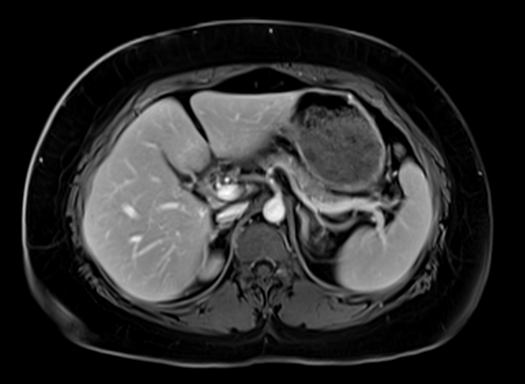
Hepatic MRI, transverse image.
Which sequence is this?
T1 fat-sat after contrast, delayed phase.
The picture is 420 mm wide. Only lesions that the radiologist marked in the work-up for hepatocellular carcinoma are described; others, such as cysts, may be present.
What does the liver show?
This image shows a 1.4 cm segment V lesion. It remains hyperintense to the liver in the delayed phase without washout and shows no capsule.
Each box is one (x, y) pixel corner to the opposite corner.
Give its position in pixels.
Position of the lesion: (199, 205) to (209, 217).
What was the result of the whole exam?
Reading of the full exam: LR-2 (probably benign). Final label: hemangioma.